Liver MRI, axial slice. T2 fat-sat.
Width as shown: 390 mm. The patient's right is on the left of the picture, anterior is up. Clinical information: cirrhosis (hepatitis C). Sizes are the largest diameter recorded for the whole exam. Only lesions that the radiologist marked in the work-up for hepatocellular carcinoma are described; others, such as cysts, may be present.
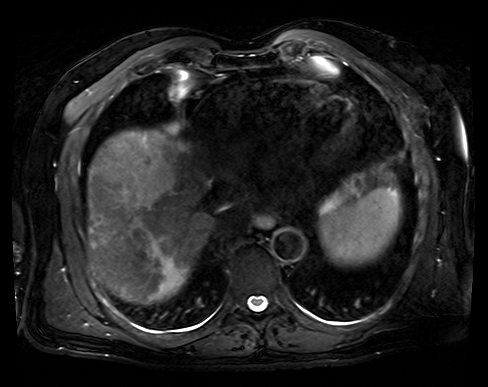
- Findings: There is a mass of 7.0 cm in segment VIII. It is slightly brighter than the liver on T2.
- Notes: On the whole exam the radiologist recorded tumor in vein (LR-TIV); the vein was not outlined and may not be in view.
- Impression: Recorded as hepatocellular carcinoma.